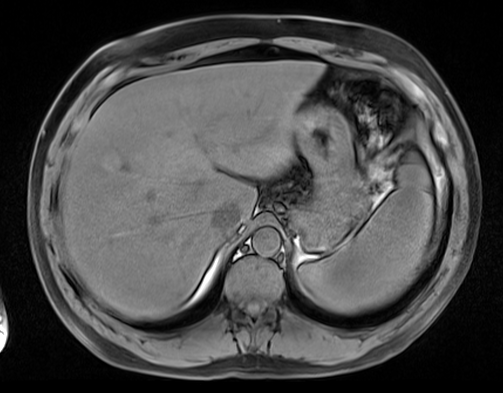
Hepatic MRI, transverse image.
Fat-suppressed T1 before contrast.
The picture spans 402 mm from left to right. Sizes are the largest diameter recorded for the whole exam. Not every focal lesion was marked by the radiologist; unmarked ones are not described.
- Findings: A 22 mm segment 8 observation is seen. It is slightly brighter than the liver on pre-contrast T1. An observation of 70 mm in segment 1 is seen. It is darker than the liver on pre-contrast T1. It is cut away from its widest part here.
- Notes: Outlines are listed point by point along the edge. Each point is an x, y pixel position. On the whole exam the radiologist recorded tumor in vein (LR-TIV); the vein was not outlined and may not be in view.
- Position: Outline of the observation in segment 8: (108, 151) (118, 152) (122, 160) (122, 166) (117, 172) (107, 172) (105, 170) (103, 159). Outline of the observation in segment 1: (188, 172) (208, 174) (221, 186) (223, 191) (221, 197) (213, 203) (191, 203) (186, 200) (182, 200) (178, 196) (175, 186) (181, 177).
- Impression: Whole exam. The observation in segment 8: LR-3, biopsy-proven dysplastic nodule. The observation in segment 1: recorded as HCC.